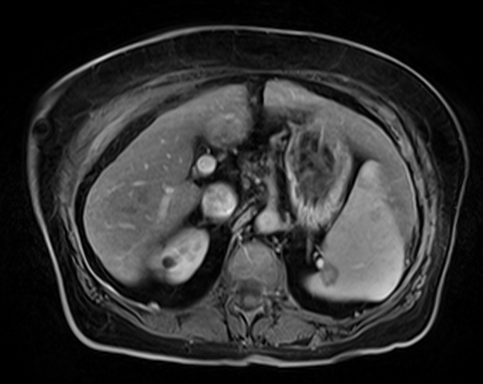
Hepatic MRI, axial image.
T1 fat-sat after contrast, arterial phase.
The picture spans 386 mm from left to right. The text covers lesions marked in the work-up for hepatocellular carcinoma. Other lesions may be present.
Reading: 4.4 cm segment 4 lesion. It has nearly the same signal as the liver in the arterial phase. The radiologist also recorded arterial phase hyperenhancement, which is hard to see on this image.
IMPRESSION: With all sequences, the radiologist's category is LR-5 (definitely HCC). Diagnosed as hepatocellular carcinoma on imaging.